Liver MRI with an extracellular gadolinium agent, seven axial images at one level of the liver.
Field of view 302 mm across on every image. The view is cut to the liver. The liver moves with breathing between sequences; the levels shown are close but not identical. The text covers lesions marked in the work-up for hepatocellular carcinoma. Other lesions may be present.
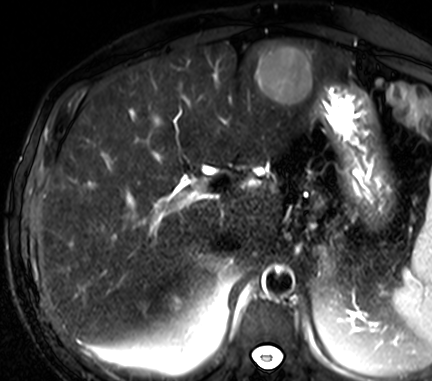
Image 1 of 7: Fat-suppressed T2. An observation of 42 mm in segment 3 is brighter than the liver on T2.
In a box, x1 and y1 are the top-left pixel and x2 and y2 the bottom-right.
Bounding box of the observation: x1=260 y1=49 x2=310 y2=102.
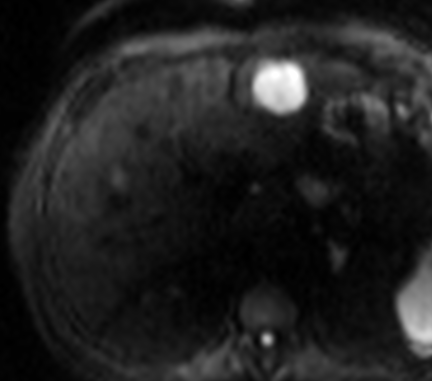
Image 2 of 7: DWI at high b-value (b = 800). The observation is markedly hyperintense on high b-value diffusion. Position of the observation: x1=253 y1=59 x2=308 y2=114.
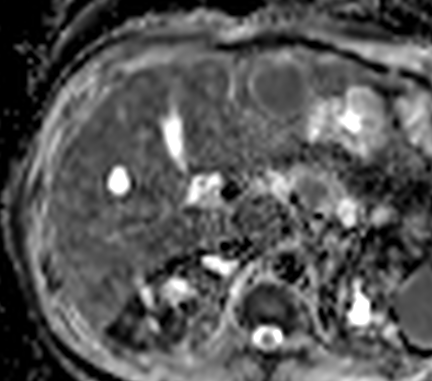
Image 3 of 7: Apparent diffusion coefficient map. The observation has a lower ADC than the liver. Position of the observation: x1=253 y1=64 x2=303 y2=109.
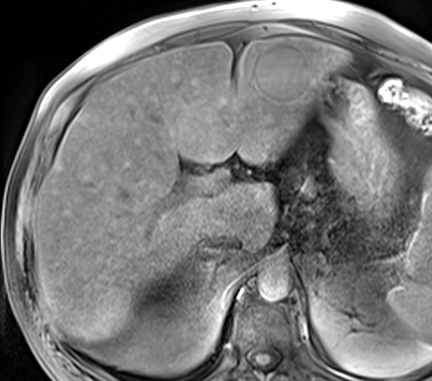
Image 4 of 7: Pre-contrast T1 with fat suppression. The observation has nearly the same signal as the liver on pre-contrast T1. Bounding box of the observation: x1=256 y1=48 x2=311 y2=98.
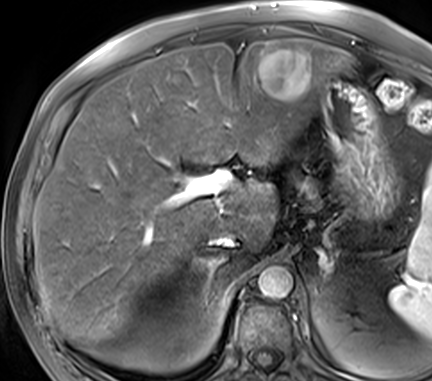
Image 5 of 7: Fat-suppressed T1, arterial phase. The observation shows arterial phase hyperenhancement. The observation lies within x1=259 y1=49 x2=308 y2=98.
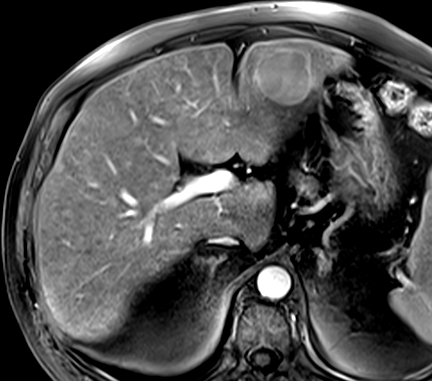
Image 6 of 7: Fat-suppressed T1, portal venous phase. The observation is brighter than the liver in the portal venous phase. Bounding box of the observation: x1=257 y1=51 x2=309 y2=103.
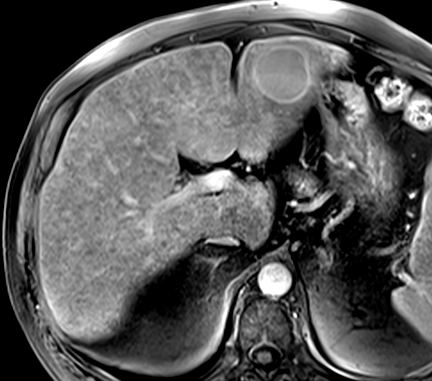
Image 7 of 7: Delayed phase T1 with fat suppression. The observation is about isointense to the liver in the delayed phase and is bordered by an enhancing capsule. Bounding box of the observation: x1=254 y1=46 x2=308 y2=102.
Reading: Washout was recorded for this lesion and is subtle at most on these images. It restricts diffusion: bright at high b-value and dark on the ADC map.
Impression: Observation of 42 mm in segment 3. Major features: arterial phase hyperenhancement, washout and an enhancing capsule. LI-RADS category LR-5 (definitely HCC). Diagnosed as hepatocellular carcinoma on imaging.